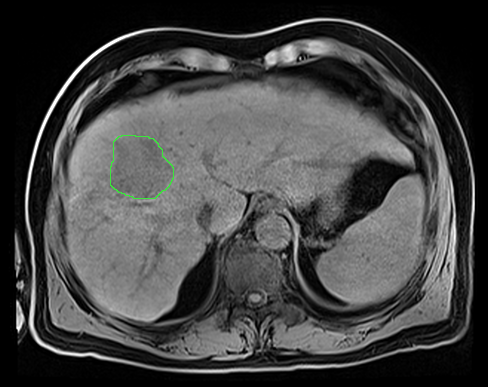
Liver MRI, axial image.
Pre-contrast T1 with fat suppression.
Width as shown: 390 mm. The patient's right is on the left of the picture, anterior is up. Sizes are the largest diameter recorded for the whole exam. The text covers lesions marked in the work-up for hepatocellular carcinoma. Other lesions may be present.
Findings: A 70 mm lesion in segment 8 is seen. It is hypointense on pre-contrast T1.
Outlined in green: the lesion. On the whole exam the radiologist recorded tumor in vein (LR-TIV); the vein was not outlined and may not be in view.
IMPRESSION: Recorded as hepatocellular carcinoma.